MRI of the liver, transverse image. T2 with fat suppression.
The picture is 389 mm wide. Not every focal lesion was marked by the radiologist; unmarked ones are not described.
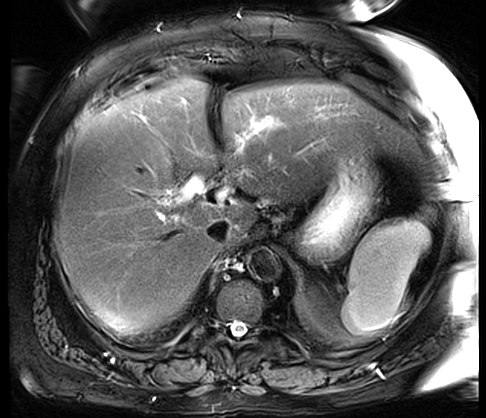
This patient had no HCC. Chronic liver disease without cirrhosis.
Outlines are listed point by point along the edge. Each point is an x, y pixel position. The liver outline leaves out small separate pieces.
Liver outline: (182, 81) (197, 81) (202, 84) (205, 91) (205, 133) (222, 153) (227, 140) (223, 107) (231, 93) (269, 81) (317, 81) (351, 93) (371, 106) (411, 140) (420, 156) (409, 158) (395, 153) (344, 150) (332, 160) (324, 177) (313, 187) (284, 199) (266, 199) (229, 182) (217, 182) (208, 187) (202, 173) (189, 175) (174, 196) (153, 208) (153, 212) (162, 221) (169, 220) (171, 209) (186, 208) (198, 202) (222, 208) (248, 205) (254, 215) (247, 225) (234, 234) (230, 233) (232, 223) (229, 220) (214, 220) (204, 230) (204, 236) (213, 240) (220, 248) (199, 270) (173, 310) (153, 327) (121, 332) (107, 325) (78, 293) (63, 255) (58, 210) (78, 145) (87, 127) (130, 99).